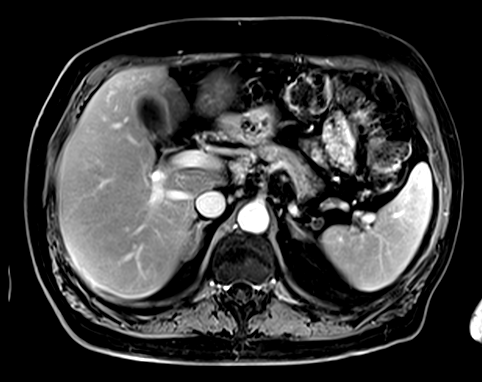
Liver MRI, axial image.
Delayed phase T1 with fat suppression.
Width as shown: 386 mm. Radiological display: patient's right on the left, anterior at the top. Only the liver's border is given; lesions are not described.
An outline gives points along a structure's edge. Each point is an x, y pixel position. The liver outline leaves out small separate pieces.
The outline of the liver runs through 130,71 162,71 167,78 167,98 170,119 155,96 150,95 145,97 146,135 156,142 157,150 161,154 165,157 182,158 184,160 196,161 198,163 226,163 234,171 232,181 212,197 210,203 204,210 192,240 184,257 179,263 177,270 165,284 145,296 121,296 102,290 88,273 78,255 69,244 58,216 58,185 60,183 60,171 63,163 63,155 66,151 69,137 83,113 102,94 111,82 124,72.